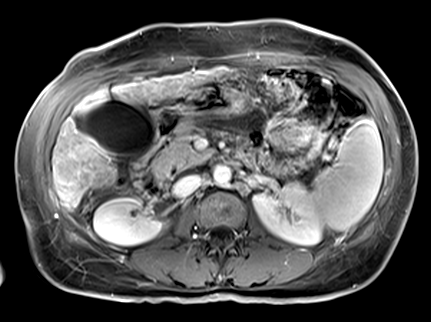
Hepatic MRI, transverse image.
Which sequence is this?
T1 fat-sat after contrast, delayed phase.
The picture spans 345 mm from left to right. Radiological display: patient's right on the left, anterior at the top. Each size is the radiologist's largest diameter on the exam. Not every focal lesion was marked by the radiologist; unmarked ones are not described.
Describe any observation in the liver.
There is a 21 mm segment 6 lesion. It is partly darker than the liver in the delayed phase (subtle washout).
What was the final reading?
On the whole exam it was read as LR-5 (definitely HCC). Diagnosed as hepatocellular carcinoma on imaging.